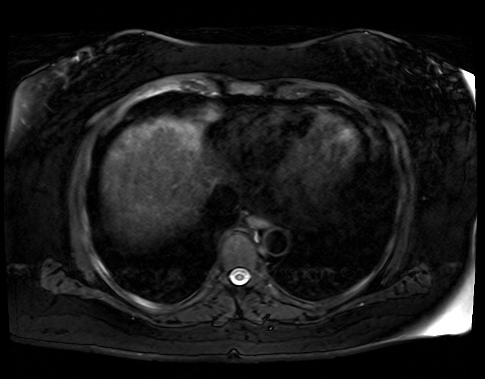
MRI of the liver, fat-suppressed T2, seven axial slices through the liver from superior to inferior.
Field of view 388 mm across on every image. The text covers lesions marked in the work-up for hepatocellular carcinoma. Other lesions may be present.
1.
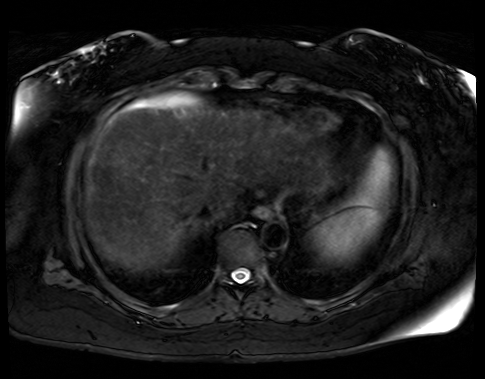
2.
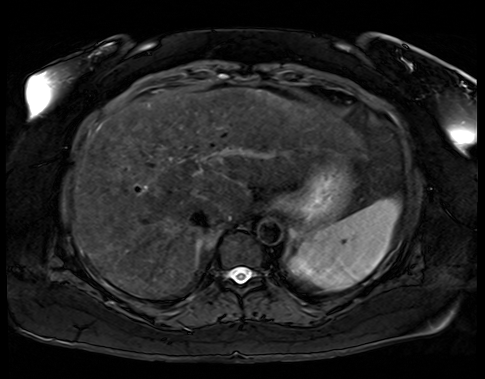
3.
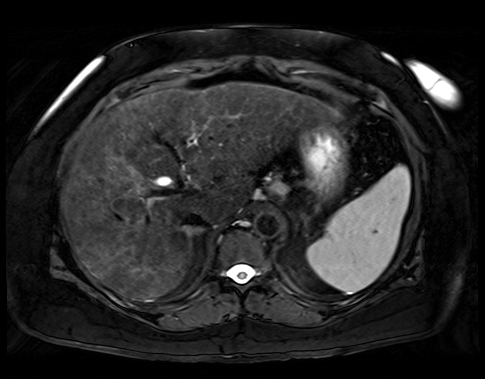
4.
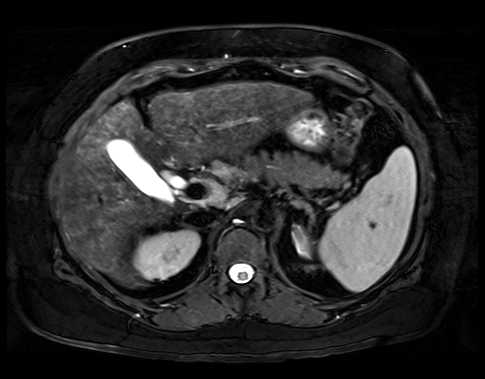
5.
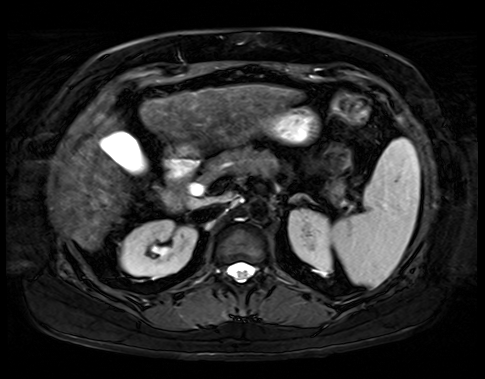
6.
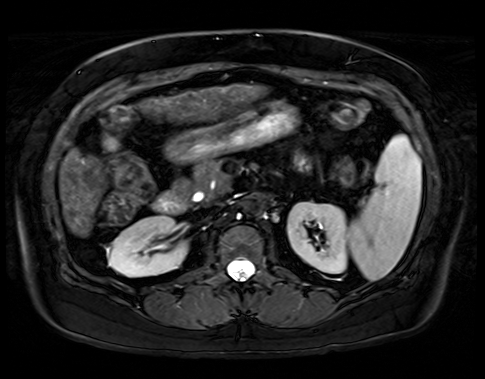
7.
Conclusion: This patient had no HCC. The liver is cirrhotic.